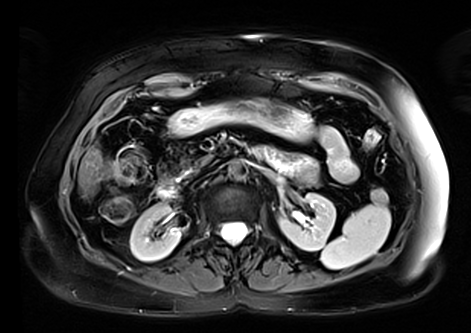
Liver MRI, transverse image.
T2 with fat suppression.
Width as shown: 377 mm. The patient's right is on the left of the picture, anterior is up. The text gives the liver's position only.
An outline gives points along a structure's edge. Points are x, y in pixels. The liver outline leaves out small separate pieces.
Liver outline: (94, 148) (96, 148) (102, 161) (113, 167) (113, 172) (111, 176) (98, 181) (97, 188) (94, 193) (88, 193) (80, 188) (80, 170) (89, 153).